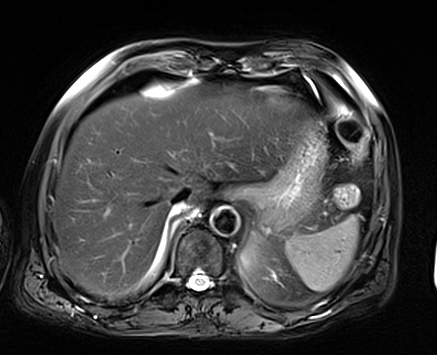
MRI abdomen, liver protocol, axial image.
Fat-suppressed T2.
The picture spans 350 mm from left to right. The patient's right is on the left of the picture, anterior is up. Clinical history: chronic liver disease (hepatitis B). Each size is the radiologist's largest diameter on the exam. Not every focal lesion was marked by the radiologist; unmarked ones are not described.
This patient had no HCC.
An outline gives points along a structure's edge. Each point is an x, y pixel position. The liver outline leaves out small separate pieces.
The liver's border passes through 213,92 249,95 275,103 277,111 298,130 292,147 268,176 248,180 219,180 211,175 205,175 202,179 208,185 208,192 199,199 194,200 192,198 194,190 191,184 185,184 175,193 167,196 164,199 167,204 166,212 163,215 152,258 140,277 119,288 102,288 93,285 69,264 58,232 58,210 63,191 61,185 64,166 74,136 93,113 128,97 174,100 183,97 197,97.